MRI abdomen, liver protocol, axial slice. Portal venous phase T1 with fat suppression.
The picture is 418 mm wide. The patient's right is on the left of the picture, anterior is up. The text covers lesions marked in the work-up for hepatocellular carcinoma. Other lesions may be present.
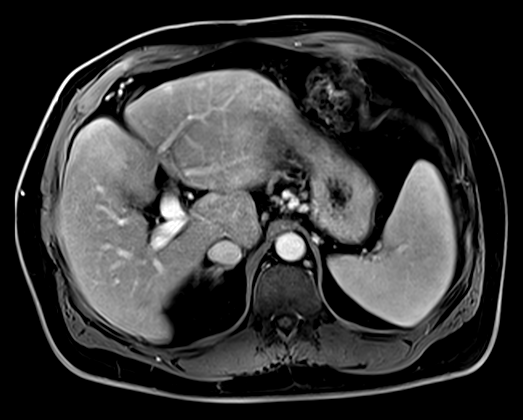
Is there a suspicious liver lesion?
A 32 mm segment IV lesion is seen. It remains hyperintense to the liver in the portal venous phase without washout.
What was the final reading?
On the whole exam it was read as LR-5 (definitely HCC). Diagnosed as hepatocellular carcinoma on imaging.